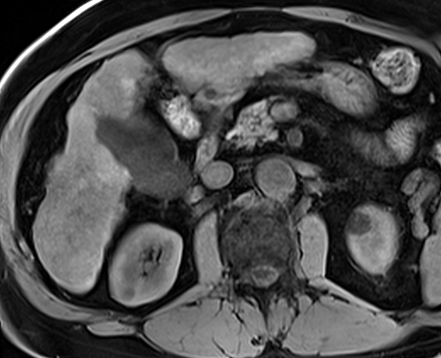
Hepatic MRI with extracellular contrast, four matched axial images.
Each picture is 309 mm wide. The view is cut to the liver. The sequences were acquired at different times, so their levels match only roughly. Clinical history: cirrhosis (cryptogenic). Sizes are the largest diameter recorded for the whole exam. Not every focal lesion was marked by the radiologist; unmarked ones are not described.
Image 1: Fat-suppressed T1 before contrast. The mass of 45 mm in segment IV cannot be told from the liver on pre-contrast T1.
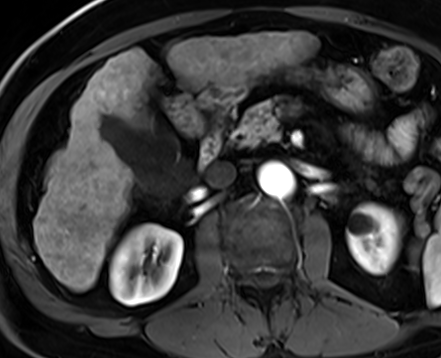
Image 2: Fat-suppressed T1, arterial phase. The mass is brighter than the liver in the arterial phase.
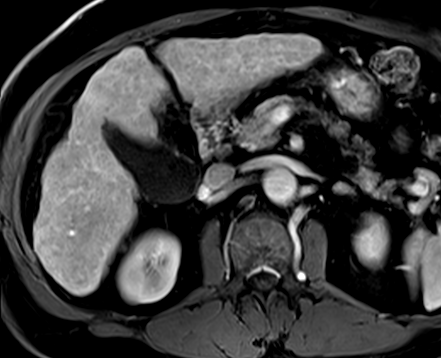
Image 3: Fat-suppressed T1, portal venous phase. The mass has nearly the same signal as the liver in the portal venous phase.
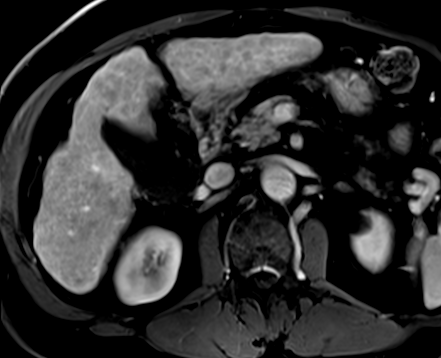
Image 4: T1 fat-sat after contrast, delayed phase. The mass is partly darker than the liver in the delayed phase (subtle washout).
Major LI-RADS features recorded: arterial phase hyperenhancement and washout. LR-5 (definitely HCC). HCC by imaging criteria.